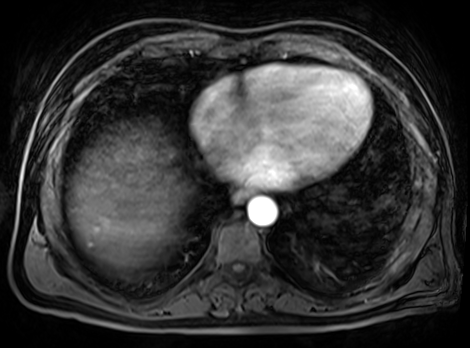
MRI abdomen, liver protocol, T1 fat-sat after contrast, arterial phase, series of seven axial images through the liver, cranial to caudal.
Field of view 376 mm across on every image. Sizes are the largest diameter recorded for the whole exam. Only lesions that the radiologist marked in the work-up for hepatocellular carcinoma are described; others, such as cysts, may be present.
Image 1
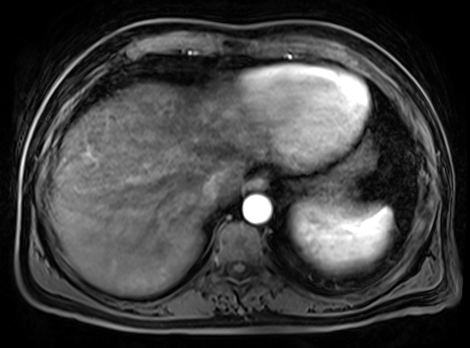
Image 2
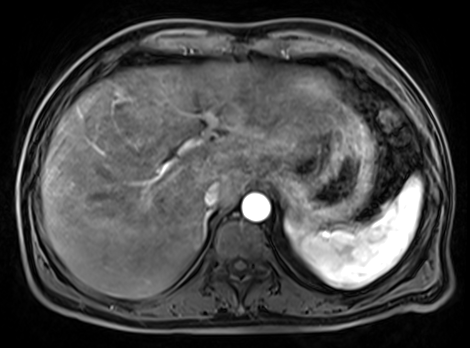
Image 3
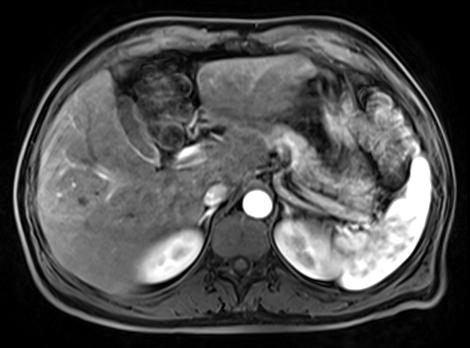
Image 4
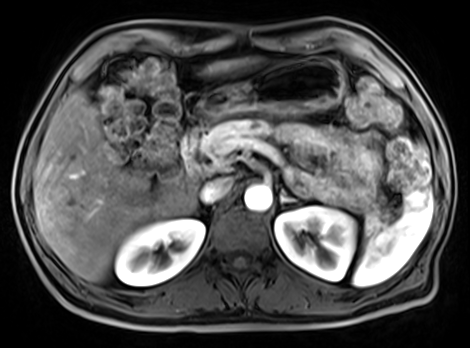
Image 5
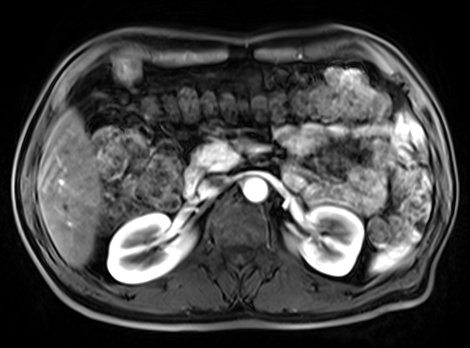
Image 6
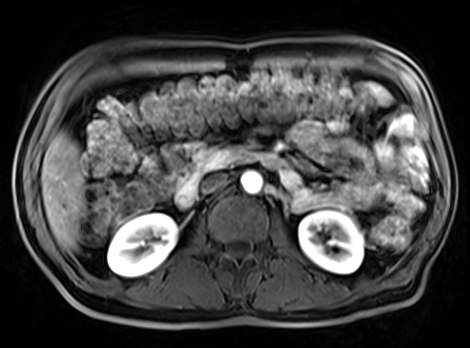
Image 7
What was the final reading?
No hepatocellular carcinoma was diagnosed in this patient. The liver is cirrhotic.